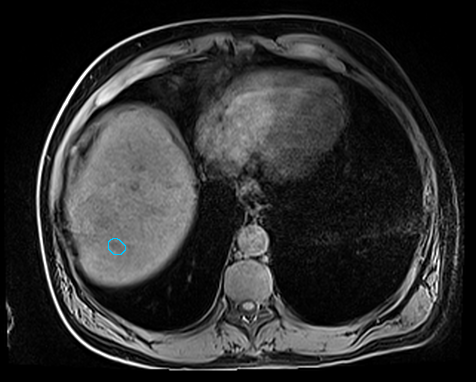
MRI of the liver, axial slice.
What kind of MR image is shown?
Fat-suppressed T1 before contrast.
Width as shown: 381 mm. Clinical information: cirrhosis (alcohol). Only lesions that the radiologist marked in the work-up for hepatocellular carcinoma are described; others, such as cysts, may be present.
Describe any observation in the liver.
A lesion of 13 mm in segment VII is seen. It has low signal on pre-contrast T1.
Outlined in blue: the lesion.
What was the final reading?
With all sequences, the radiologist's category is LI-RADS LR-2. Recorded as a hemangioma.